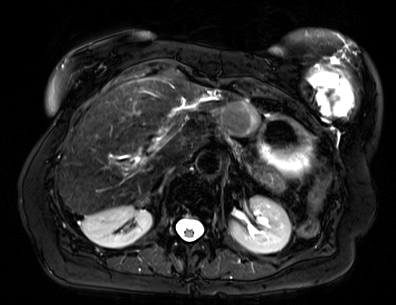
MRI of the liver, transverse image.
T2 with fat suppression.
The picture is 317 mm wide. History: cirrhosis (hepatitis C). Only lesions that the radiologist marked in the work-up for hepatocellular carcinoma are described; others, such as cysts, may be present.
A 32 mm observation in the liver is seen. It is mildly hyperintense on T2. On the whole exam it was read as LR-5, definitely HCC. Biopsy: moderately differentiated hepatocellular carcinoma.